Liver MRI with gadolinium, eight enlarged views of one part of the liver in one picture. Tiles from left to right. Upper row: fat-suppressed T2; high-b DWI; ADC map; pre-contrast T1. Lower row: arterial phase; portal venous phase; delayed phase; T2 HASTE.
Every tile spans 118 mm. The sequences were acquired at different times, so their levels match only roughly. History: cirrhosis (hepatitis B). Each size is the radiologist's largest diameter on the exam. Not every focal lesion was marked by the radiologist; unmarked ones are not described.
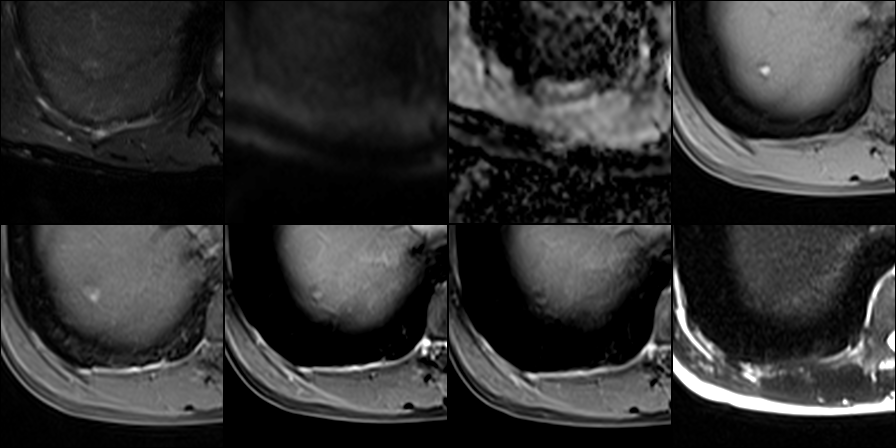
{"findings": "There is a 10 mm lesion in segment 7. It can be seen on T2. It has high signal on pre-contrast T1. It is brighter than the liver in the arterial phase. It washes out in the portal venous phase and shows no capsule. It shows washout in the delayed phase. It has no correlate on high b-value diffusion or on the ADC map. No restricted diffusion is seen.",
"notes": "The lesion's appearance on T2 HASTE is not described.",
"impression": "Lesion of 10 mm in segment 7. Major LI-RADS features recorded: arterial phase hyperenhancement and washout. Further features on the exam: blood products in the lesion. LR-5, definitely HCC. HCC by imaging criteria."}